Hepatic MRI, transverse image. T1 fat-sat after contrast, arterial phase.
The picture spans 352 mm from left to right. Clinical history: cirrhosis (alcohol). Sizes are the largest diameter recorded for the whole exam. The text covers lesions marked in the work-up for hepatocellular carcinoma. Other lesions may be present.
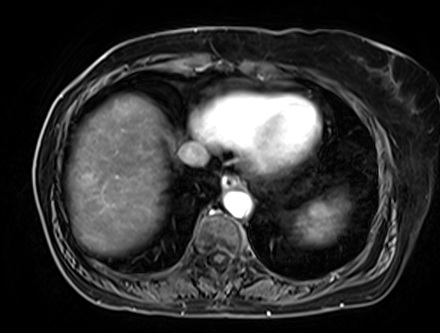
- Findings: There is a 1.4 cm segment 7 lesion. It shows arterial phase hyperenhancement. It is cut away from its widest part here.
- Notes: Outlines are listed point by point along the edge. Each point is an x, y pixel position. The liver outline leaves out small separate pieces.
- Impression: Reading of the full exam: LR-5 (definitely HCC). HCC by imaging criteria.
The outline of the liver runs through 122,98 143,99 151,105 166,124 168,133 166,137 165,177 160,209 152,223 146,229 139,244 131,250 102,250 90,247 83,242 75,232 73,193 76,159 82,135 91,119 96,114 105,110 113,102.